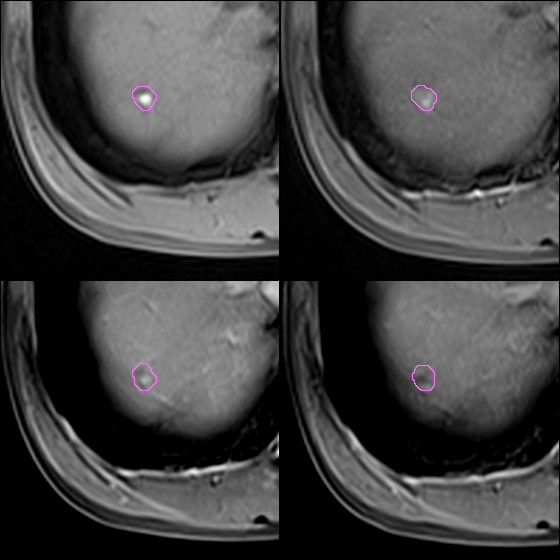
Liver MRI with gadolinium, four enlarged views of one part of the liver in one picture.
Tiles from left to right. Upper row: pre-contrast T1; arterial phase. Lower row: portal venous phase; delayed phase.
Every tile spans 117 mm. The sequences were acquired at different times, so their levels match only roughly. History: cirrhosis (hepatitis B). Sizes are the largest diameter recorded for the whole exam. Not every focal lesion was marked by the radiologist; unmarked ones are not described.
Reading: There is a 10 mm segment 7 lesion. It is brighter than the liver on pre-contrast T1. It is hyperintense in the arterial phase. It has nearly the same signal as the liver in the portal venous phase and has no enhancing capsule. It shows washout in the delayed phase.
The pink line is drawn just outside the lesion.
IMPRESSION: 10 mm segment 7 lesion. Also recorded: blood products in the lesion. LR-5 (definitely HCC). HCC by imaging criteria.